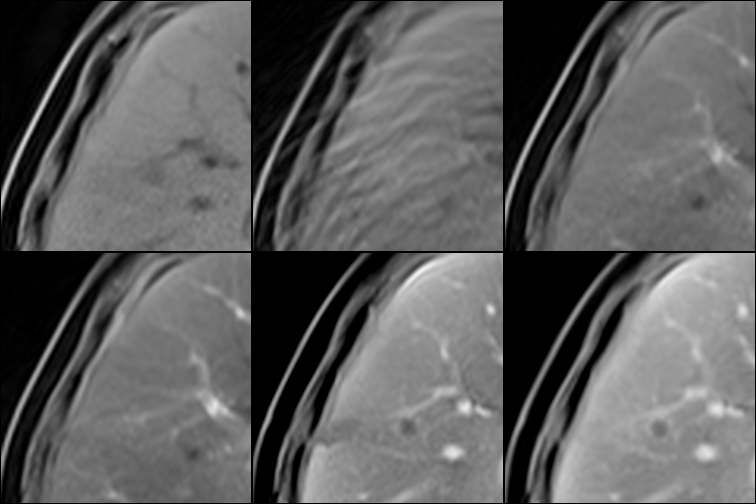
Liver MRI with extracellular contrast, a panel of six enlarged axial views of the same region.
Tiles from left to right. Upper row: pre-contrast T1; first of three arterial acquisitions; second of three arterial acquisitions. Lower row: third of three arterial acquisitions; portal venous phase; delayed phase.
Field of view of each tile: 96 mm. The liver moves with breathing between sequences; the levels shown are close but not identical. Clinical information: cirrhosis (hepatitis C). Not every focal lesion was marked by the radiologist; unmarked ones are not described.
FINDINGS: There is an observation of 1.2 cm in segment VIII. It has low signal on pre-contrast T1. It enhances at its periphery in the arterial phase. It is darker than the liver in the portal venous phase. It is darker than the liver in the delayed phase. An enhancing capsule was recorded for this lesion.
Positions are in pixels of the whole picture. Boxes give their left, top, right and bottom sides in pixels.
Position of the observation on the pre-contrast T1 tile: left=146, top=166, right=166, bottom=184.
IMPRESSION: 1.2 cm observation in segment VIII. Also recorded: fat in the lesion. LI-RADS LR-4. The major features alone give LR-3; ancillary features allow a step up to LR-4. Tissue diagnosis: moderately differentiated HCC.